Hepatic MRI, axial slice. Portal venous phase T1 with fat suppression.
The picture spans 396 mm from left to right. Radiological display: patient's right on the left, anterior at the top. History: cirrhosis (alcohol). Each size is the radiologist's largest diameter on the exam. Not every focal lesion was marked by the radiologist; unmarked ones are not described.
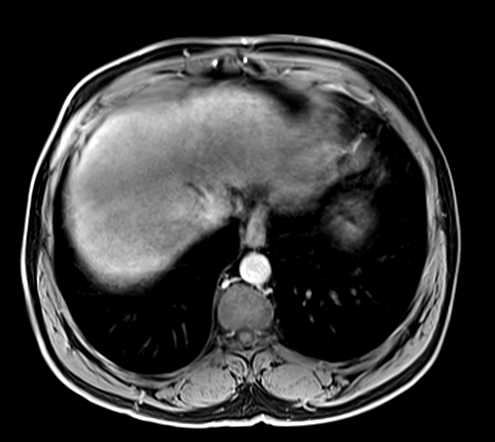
IMPRESSION: This patient had no HCC.